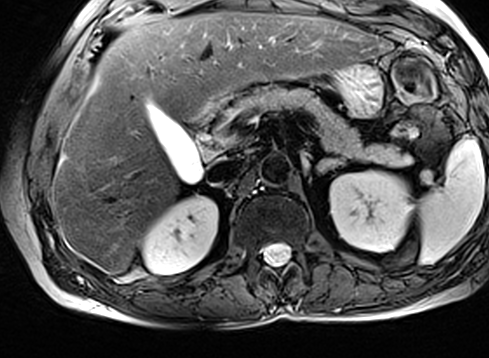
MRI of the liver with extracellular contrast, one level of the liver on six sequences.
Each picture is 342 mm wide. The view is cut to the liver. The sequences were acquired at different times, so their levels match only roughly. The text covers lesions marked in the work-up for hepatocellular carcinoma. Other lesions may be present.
Image 1 of 6: T2 with fat suppression.
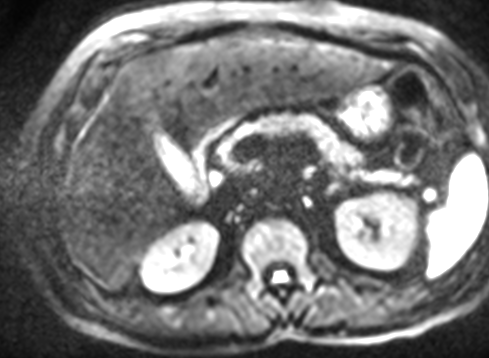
Image 2 of 6: DWI at high b-value (b = 800 s/mm²).
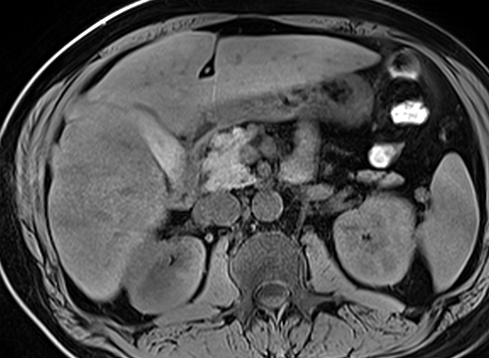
Image 3 of 6: Unenhanced T1 fat-sat.
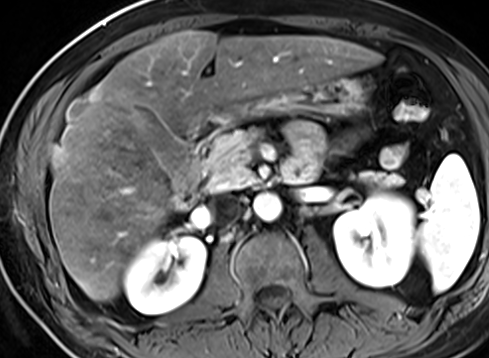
Image 4 of 6: Arterial phase T1 with fat suppression.
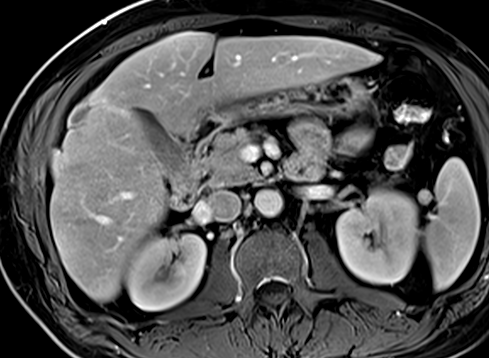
Image 5 of 6: Fat-suppressed T1, portal venous phase.
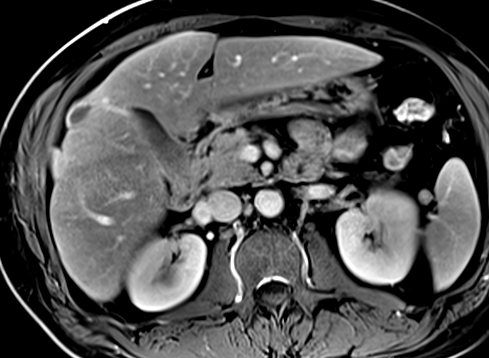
Image 6 of 6: T1 fat-sat after contrast, delayed phase.
IMPRESSION: No hepatocellular carcinoma was diagnosed in this patient. Known cirrhosis.